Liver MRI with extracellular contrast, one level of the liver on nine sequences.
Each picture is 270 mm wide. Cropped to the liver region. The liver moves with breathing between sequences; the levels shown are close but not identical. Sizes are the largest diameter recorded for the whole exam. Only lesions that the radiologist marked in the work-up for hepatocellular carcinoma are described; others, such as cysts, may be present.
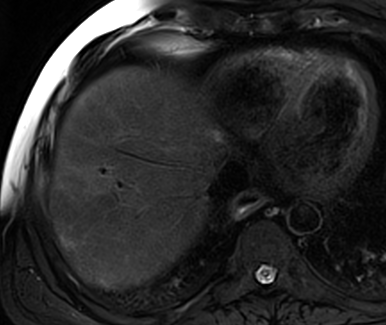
1. T2 fat-sat.
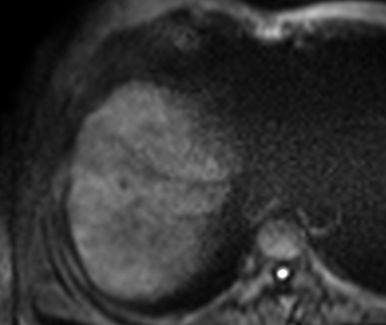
2. DWI at high b-value (b = 800 s/mm²).
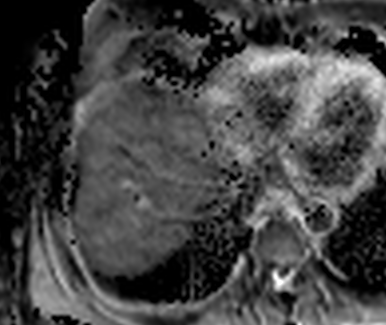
3. ADC map.
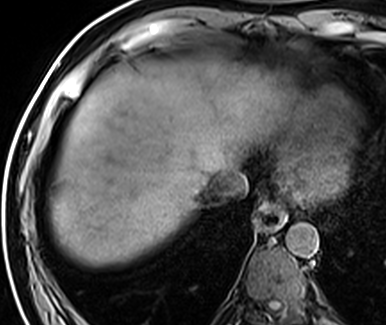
4. Pre-contrast T1 with fat suppression.
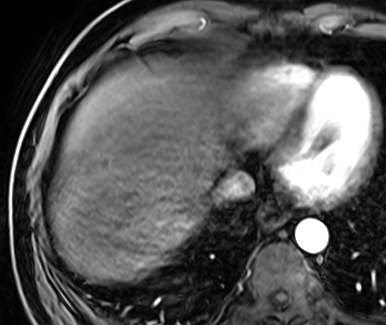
5. Arterial phase, first of three in one breath-hold.
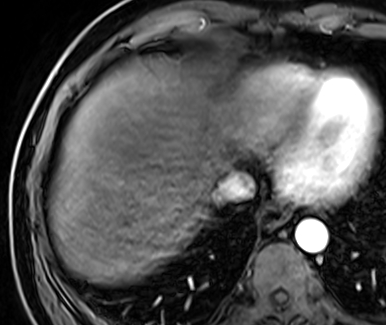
6. Arterial phase, second of three in one breath-hold.
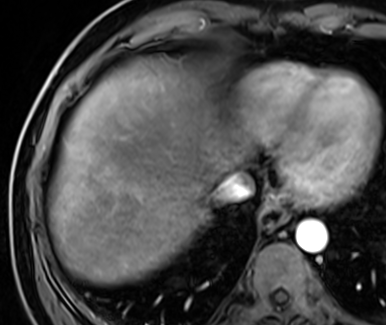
7. Third of three arterial acquisitions.
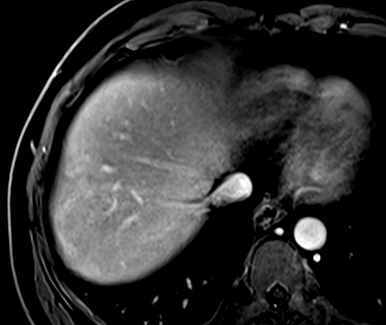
8. Fat-suppressed T1, portal venous phase.
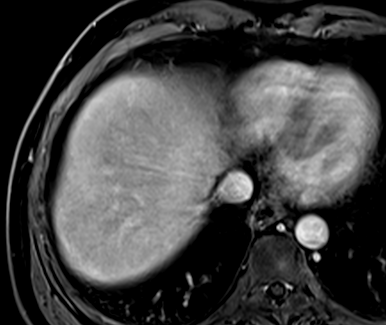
9. T1 fat-sat after contrast, delayed phase.
This patient had no HCC. Known cirrhosis.